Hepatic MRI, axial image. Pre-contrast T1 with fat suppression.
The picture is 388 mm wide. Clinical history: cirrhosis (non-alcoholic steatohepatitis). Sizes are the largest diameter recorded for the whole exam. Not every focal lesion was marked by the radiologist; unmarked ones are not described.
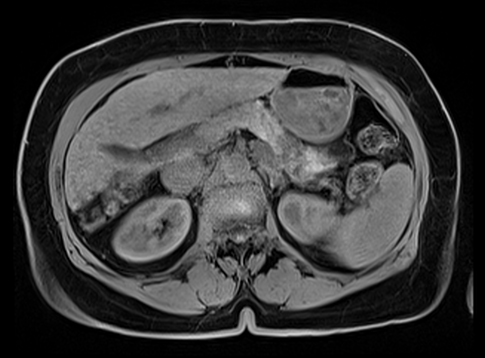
30 mm observation in segment 5. It is about isointense to the liver on pre-contrast T1.
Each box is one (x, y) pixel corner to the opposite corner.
Bounding box of the observation: (84, 163) to (110, 190).